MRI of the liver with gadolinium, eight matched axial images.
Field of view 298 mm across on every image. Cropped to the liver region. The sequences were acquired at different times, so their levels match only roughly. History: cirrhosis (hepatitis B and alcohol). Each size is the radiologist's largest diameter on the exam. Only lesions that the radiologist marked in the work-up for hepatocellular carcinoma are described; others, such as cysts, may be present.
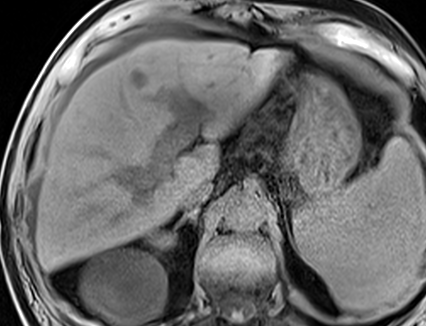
1. Unenhanced T1 fat-sat.
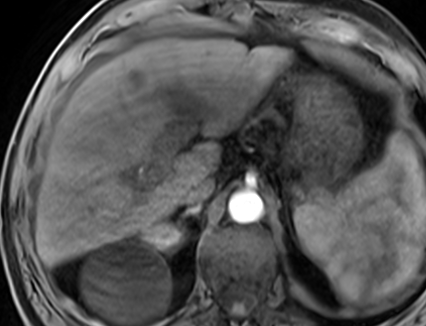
2. First of three arterial acquisitions.
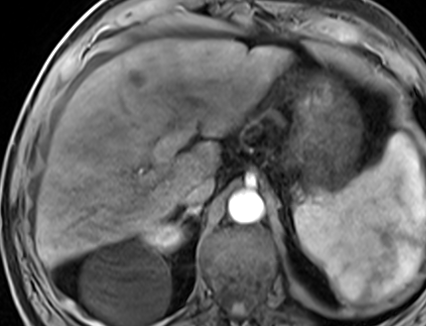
3. Second of three arterial acquisitions.
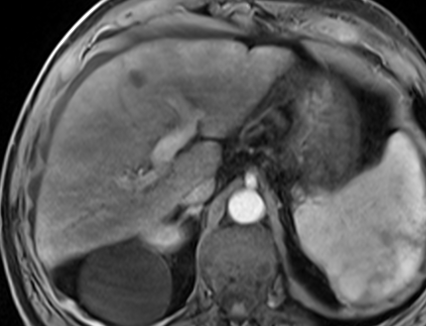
4. Arterial phase, third of three in one breath-hold.
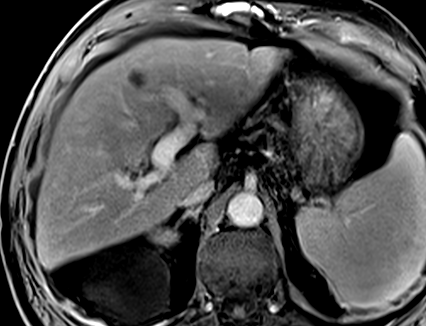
5. Fat-suppressed T1, portal venous phase.
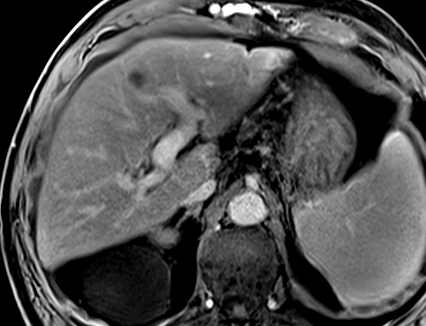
6. T1 fat-sat after contrast, delayed phase.
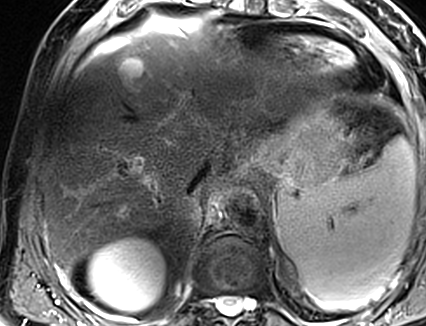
7. Fat-suppressed T2.
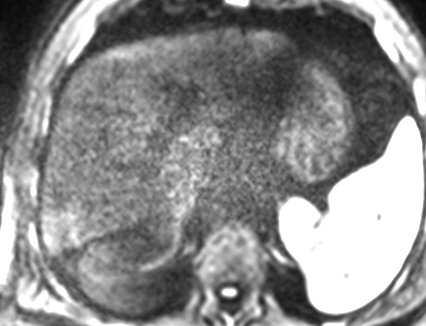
8. Diffusion-weighted, high b-value (b = 800).
This patient had no HCC.